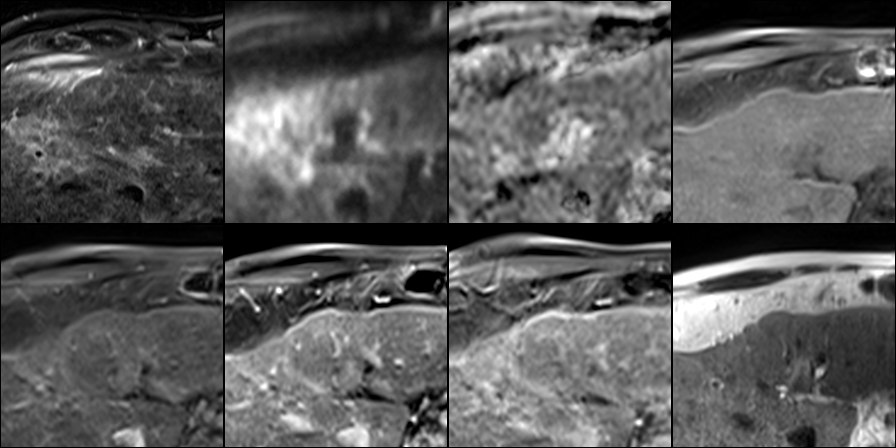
Hepatic MRI with an extracellular gadolinium agent, a panel of eight enlarged axial views of the same region.
Top row, left to right: fat-suppressed T2; high-b DWI; ADC map; pre-contrast T1. Bottom row: arterial phase; portal venous phase; delayed phase; T2 HASTE.
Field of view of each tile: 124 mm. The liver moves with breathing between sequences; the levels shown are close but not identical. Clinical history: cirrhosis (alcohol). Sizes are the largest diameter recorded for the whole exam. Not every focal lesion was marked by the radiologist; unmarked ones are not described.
No hepatocellular carcinoma was diagnosed in this patient.